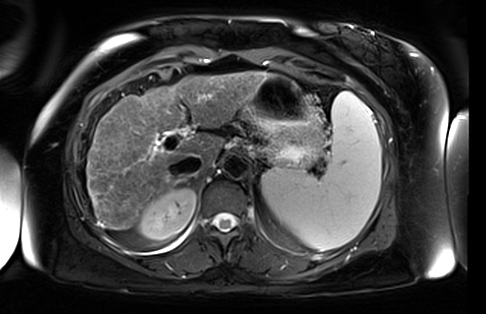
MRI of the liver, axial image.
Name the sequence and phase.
T2 fat-sat.
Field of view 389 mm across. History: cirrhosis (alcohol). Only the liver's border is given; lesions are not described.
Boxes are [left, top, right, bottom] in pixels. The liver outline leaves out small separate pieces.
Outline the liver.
The liver lies within [88, 73, 263, 224].